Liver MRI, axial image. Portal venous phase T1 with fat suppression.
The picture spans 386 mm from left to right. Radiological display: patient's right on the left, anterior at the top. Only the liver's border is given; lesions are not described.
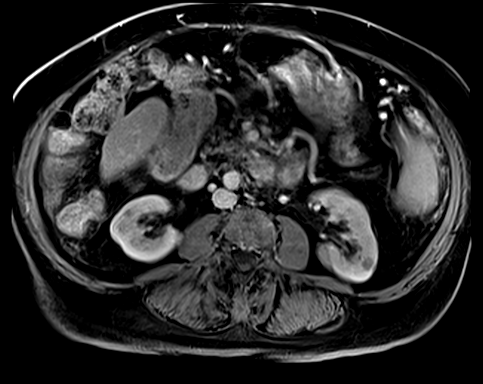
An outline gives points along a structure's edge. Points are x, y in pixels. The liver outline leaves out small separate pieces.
The outline of the liver runs through 152,101 160,101 162,104 163,114 165,116 163,125 144,152 134,160 110,171 105,165 105,154 106,145 112,131 121,120 125,120 127,117 134,114 142,105.